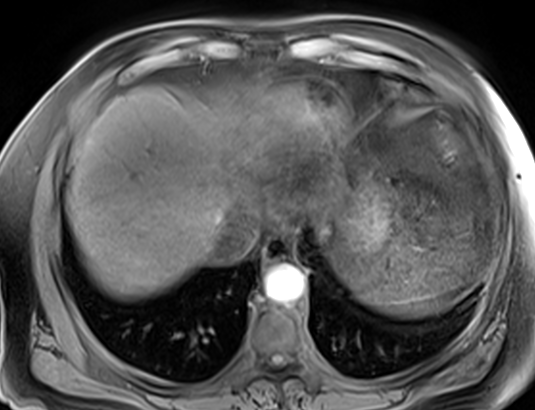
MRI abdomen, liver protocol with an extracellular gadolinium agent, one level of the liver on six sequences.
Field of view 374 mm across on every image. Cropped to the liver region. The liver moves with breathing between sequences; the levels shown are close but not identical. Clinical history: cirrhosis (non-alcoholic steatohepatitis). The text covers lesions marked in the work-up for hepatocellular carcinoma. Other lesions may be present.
1. Pre-contrast T1 with fat suppression.
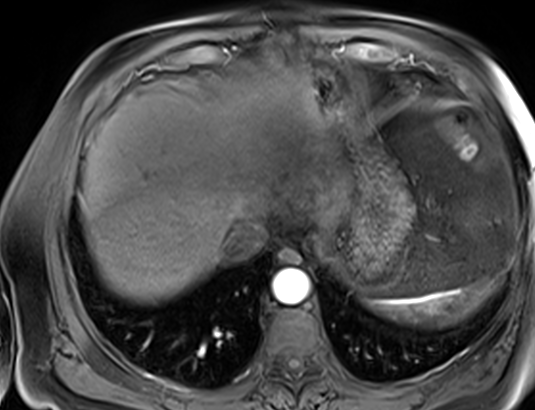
2. T1 fat-sat after contrast, arterial phase.
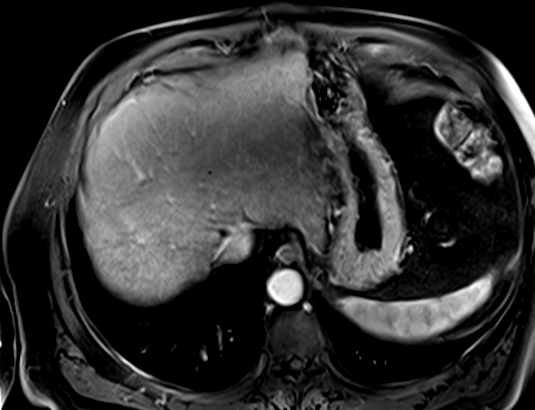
3. Fat-suppressed T1, portal venous phase.
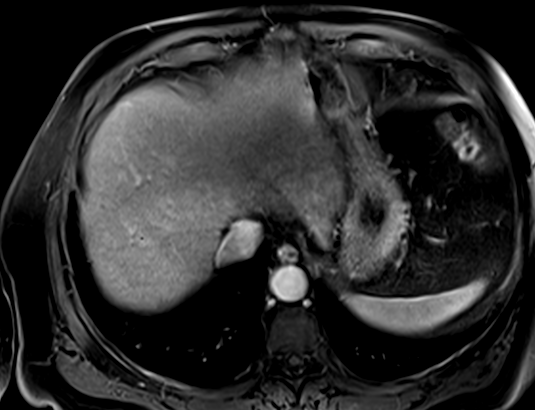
4. Fat-suppressed T1, delayed phase.
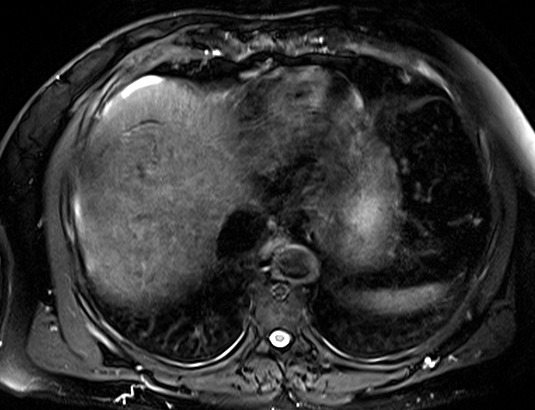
5. T2 with fat suppression.
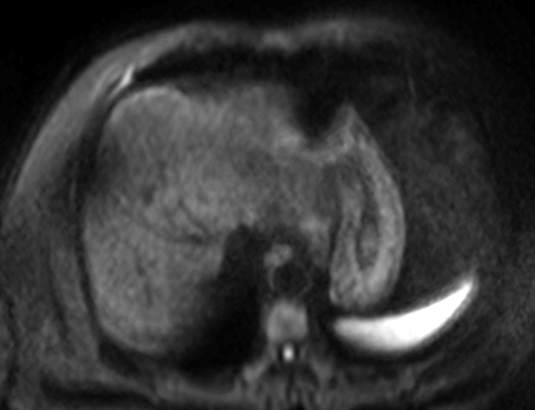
6. DWI at high b-value (b = 600 s/mm²).
{"impression": "This patient had no HCC."}